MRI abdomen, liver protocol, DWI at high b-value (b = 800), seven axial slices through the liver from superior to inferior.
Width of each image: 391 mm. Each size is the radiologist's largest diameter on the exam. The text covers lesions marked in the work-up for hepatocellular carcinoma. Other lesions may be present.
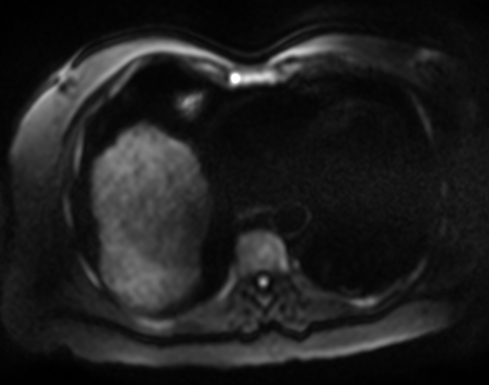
Image 1 of 7
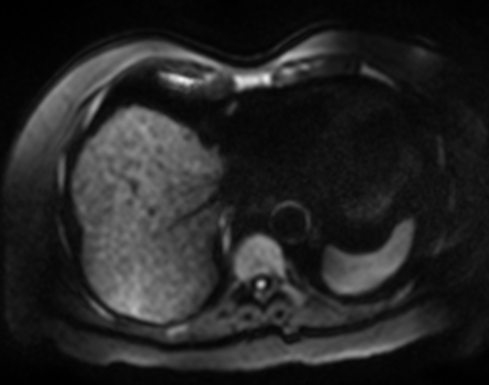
Image 2 of 7
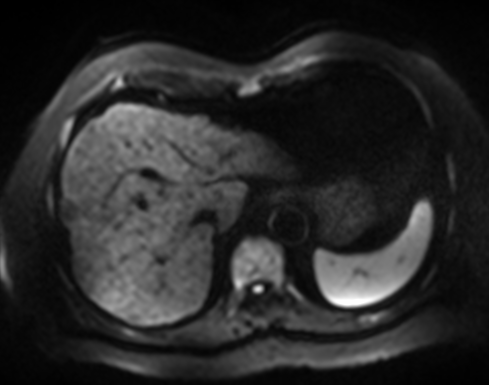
Image 3 of 7
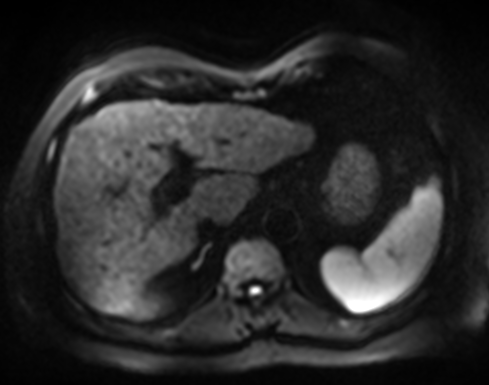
Image 4 of 7
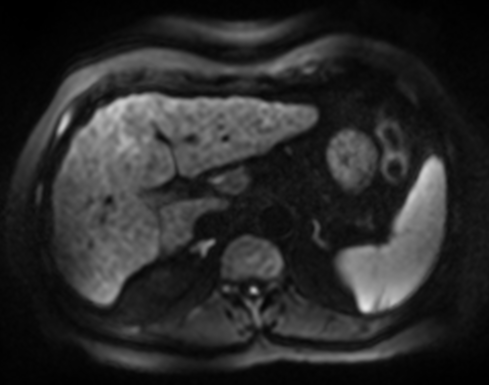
Image 5 of 7
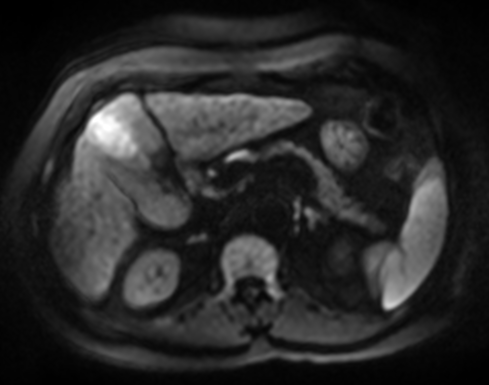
Image 6 of 7: A 45 mm mass in segment IV is brighter than the liver on high b-value diffusion.
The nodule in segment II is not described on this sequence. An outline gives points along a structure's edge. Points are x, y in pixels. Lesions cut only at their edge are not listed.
Outline of the 45 mm mass in segment IV: (102, 114) (114, 117) (122, 125) (125, 132) (135, 146) (135, 152) (133, 156) (122, 159) (107, 154) (97, 142) (91, 128) (91, 121) (95, 117).
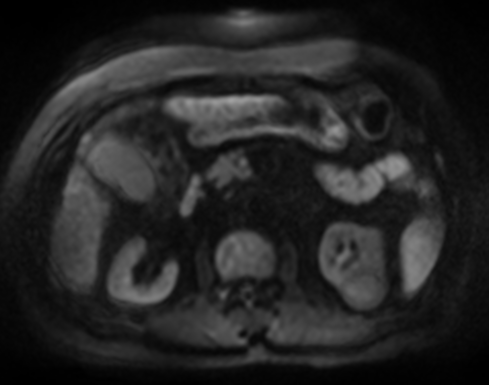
Image 7 of 7
- Findings: The 31 mm mass in segment IV has no correlate on high b-value diffusion.
- Impression: Marked on the whole exam (three): mass of 45 mm in segment IV, LR-5, HCC by imaging; mass of 31 mm in segment IV, LR-5, HCC by imaging; nodule of 10 mm in segment II, LR-3, presumed dysplastic nodule. Multiple tumors, beyond early stage by the Barcelona criteria. The liver is cirrhotic. Background liver as recorded for the exam: moderate cirrhotic distortion, a nodular contour and varices as a sign of portal hypertension.